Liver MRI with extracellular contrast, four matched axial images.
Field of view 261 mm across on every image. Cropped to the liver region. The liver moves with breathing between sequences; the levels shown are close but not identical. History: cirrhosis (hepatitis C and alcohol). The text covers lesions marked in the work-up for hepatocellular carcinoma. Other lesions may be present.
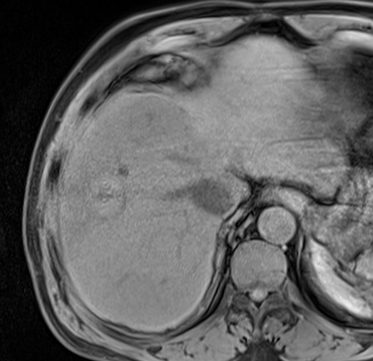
1. Fat-suppressed T1 before contrast. A 21 mm lesion in segment 8 has nearly the same signal as the liver on pre-contrast T1.
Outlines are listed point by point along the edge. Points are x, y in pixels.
Outline of the 21 mm lesion in segment 8: (63, 202) (82, 204) (84, 215) (81, 219) (74, 221) (66, 218) (60, 210) (60, 206).
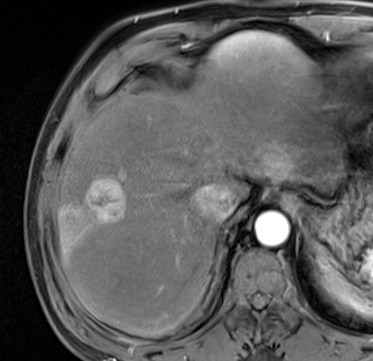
2. T1 fat-sat after contrast, arterial phase. The 21 mm lesion in segment 8 enhances more than the liver in the arterial phase. The outline of the 21 mm lesion in segment 8 runs through (69, 206) (79, 206) (81, 208) (82, 220) (79, 224) (70, 224) (63, 218) (63, 212).
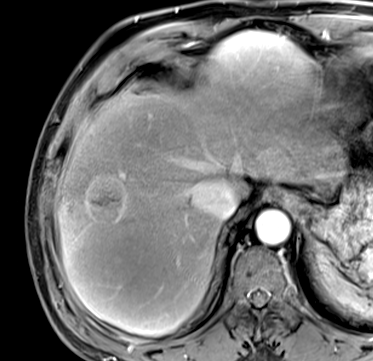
3. Portal venous phase T1 with fat suppression. The 21 mm lesion in segment 8 has nearly the same signal as the liver in the portal venous phase and has an enhancing capsule. The outline of the 21 mm lesion in segment 8 runs through (69, 204) (79, 204) (82, 208) (82, 218) (78, 223) (71, 223) (63, 216) (63, 210).
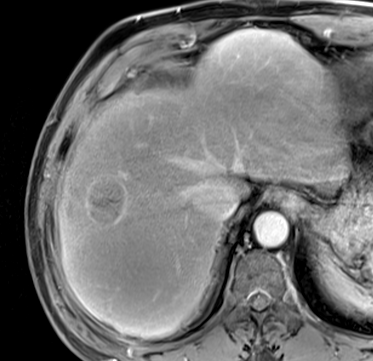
4. Delayed phase T1 with fat suppression. The 21 mm lesion in segment 8 is partly darker than the liver in the delayed phase (subtle washout). The outline of the 21 mm lesion in segment 8 runs through (69, 200) (78, 201) (80, 204) (79, 217) (73, 224) (64, 223) (61, 217) (62, 207).
Impression: Lesion of 21 mm in segment 8. LR-5, definitely HCC. HCC by imaging criteria. Another marked finding is a 37 mm lesion in segment 8 (LR-5, biopsy-proven HCC).